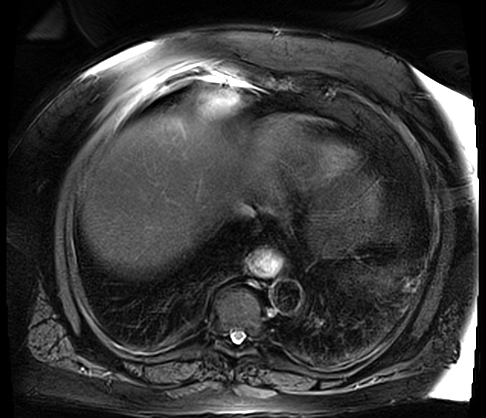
Hepatic MRI, axial slice.
T2 with fat suppression.
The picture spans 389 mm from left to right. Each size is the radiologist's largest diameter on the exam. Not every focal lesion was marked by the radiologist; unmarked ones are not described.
IMPRESSION: No HCC was found on this exam. No cirrhosis was recorded.
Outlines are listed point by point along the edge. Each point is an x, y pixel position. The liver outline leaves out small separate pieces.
Liver outline: (152, 116) (189, 116) (203, 121) (215, 122) (217, 124) (244, 125) (255, 148) (270, 162) (272, 162) (278, 170) (284, 189) (284, 197) (281, 199) (258, 199) (255, 197) (236, 198) (229, 202) (223, 211) (222, 217) (214, 228) (184, 252) (154, 268) (145, 269) (143, 271) (126, 271) (106, 263) (99, 258) (93, 250) (86, 234) (86, 206) (99, 175) (119, 141) (133, 127).